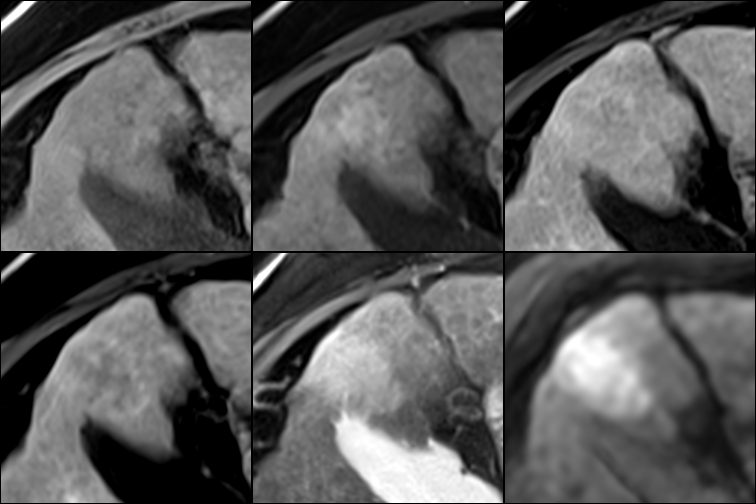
Liver MRI with an extracellular gadolinium agent, six enlarged views of one part of the liver in one picture.
Top row, left to right: pre-contrast T1; arterial phase; portal venous phase. Bottom row: delayed phase; fat-suppressed T2; high-b DWI.
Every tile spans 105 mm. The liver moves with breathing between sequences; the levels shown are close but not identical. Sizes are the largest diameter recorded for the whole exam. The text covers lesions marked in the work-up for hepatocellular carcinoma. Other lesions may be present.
FINDINGS: A 45 mm lesion in segment 4 is seen. It enhances more than the liver in the arterial phase. It has nearly the same signal as the liver in the portal venous phase. It is darker than the liver in the delayed phase (washout). It is hyperintense on high b-value diffusion. It has no correlate on pre-contrast T1.
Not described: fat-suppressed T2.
Conclusion: Lesion of 45 mm in segment 4. LR-5, definitely HCC. HCC by imaging criteria.